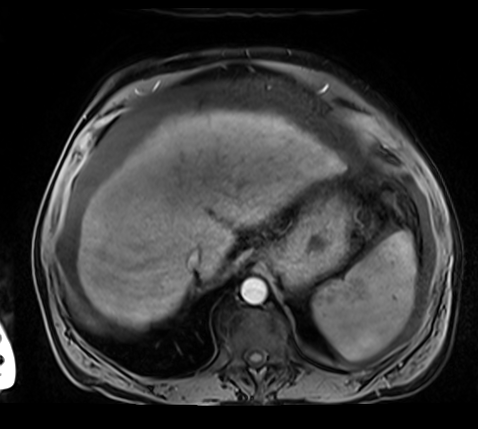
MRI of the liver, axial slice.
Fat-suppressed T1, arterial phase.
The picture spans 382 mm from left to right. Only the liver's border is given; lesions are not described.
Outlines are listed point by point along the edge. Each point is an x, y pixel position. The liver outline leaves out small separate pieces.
The outline of the liver runs through (221, 115) (254, 117) (286, 126) (321, 145) (337, 160) (340, 168) (334, 172) (323, 175) (314, 175) (305, 179) (298, 185) (292, 194) (273, 208) (261, 221) (254, 221) (250, 225) (234, 221) (223, 212) (216, 209) (203, 208) (203, 211) (221, 232) (231, 238) (231, 241) (219, 253) (211, 265) (206, 276) (202, 278) (202, 274) (200, 272) (205, 261) (204, 247) (200, 241) (195, 240) (186, 249) (182, 256) (182, 265) (189, 277) (174, 304) (161, 313) (142, 320) (126, 320) (108, 312) (90, 293) (81, 274) (80, 243) (88, 211) (103, 190) (120, 176) (134, 158) (142, 144) (163, 130) (188, 118) (214, 117).